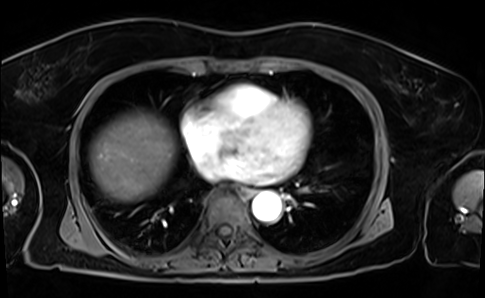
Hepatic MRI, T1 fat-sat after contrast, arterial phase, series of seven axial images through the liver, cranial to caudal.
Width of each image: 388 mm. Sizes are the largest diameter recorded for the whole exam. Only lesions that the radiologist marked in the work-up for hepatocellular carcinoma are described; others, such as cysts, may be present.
Image 1 of 7
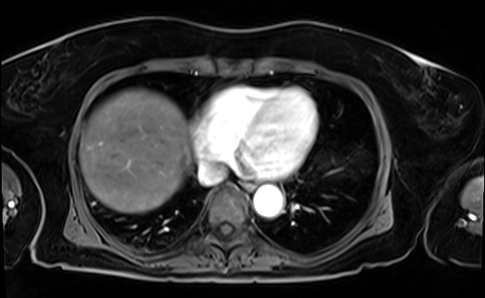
Image 2 of 7
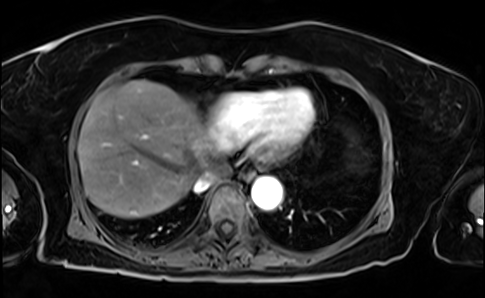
Image 3 of 7
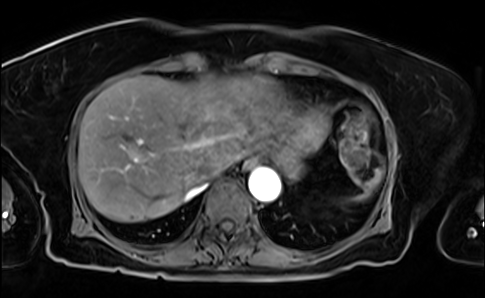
Image 4 of 7
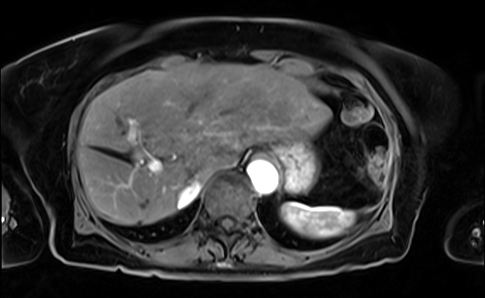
Image 5 of 7
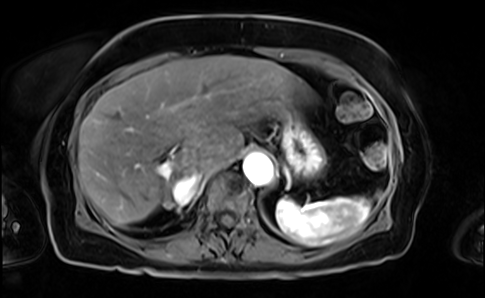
Image 6 of 7
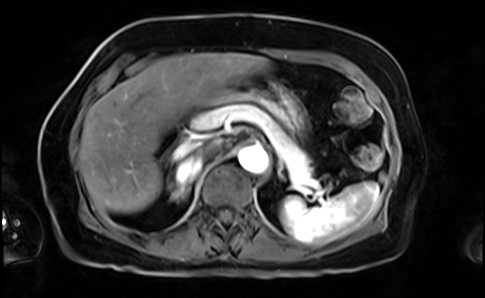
Image 7 of 7
Impression: No HCC was found on this exam. Chronic liver disease without cirrhosis.